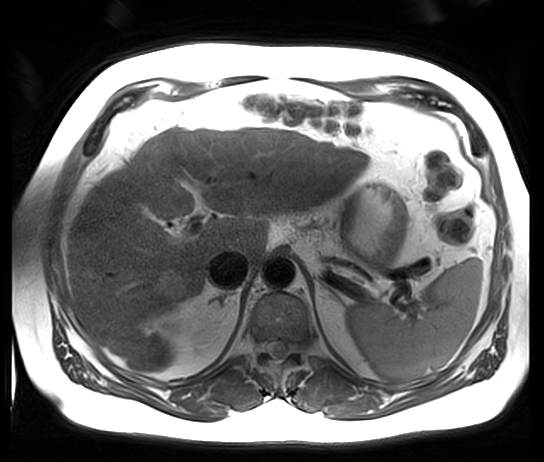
MRI abdomen, liver protocol, transverse image.
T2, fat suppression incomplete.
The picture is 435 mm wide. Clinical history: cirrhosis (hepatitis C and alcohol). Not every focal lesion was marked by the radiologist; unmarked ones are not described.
There is an observation of 32 mm in segment 6. It is slightly brighter than the liver on T2.
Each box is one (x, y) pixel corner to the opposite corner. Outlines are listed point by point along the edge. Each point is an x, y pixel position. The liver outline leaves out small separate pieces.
The observation lies within (158, 274) to (184, 300). With all sequences, the radiologist's category is LI-RADS LR-5. HCC by imaging criteria.
The outline of the liver runs through 184,128 194,130 286,131 342,146 368,155 369,158 365,166 354,177 341,184 328,196 297,208 264,213 261,219 266,225 265,243 256,263 251,263 246,255 230,246 215,250 202,269 201,289 193,296 175,303 160,321 159,332 170,348 170,357 167,364 157,369 143,369 127,364 106,350 93,337 84,323 72,291 71,278 67,271 71,229 84,199 101,177 121,165 143,143 163,133.